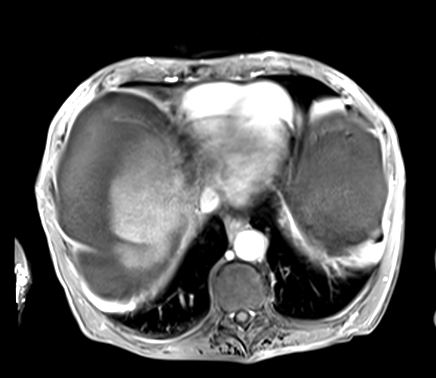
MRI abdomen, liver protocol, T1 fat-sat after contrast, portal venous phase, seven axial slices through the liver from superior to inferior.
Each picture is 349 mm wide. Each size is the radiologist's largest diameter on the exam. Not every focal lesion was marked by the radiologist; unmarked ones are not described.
Image 1
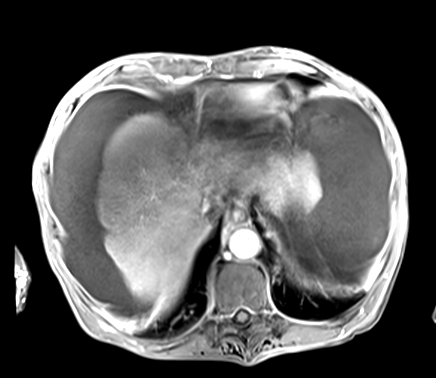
Image 2
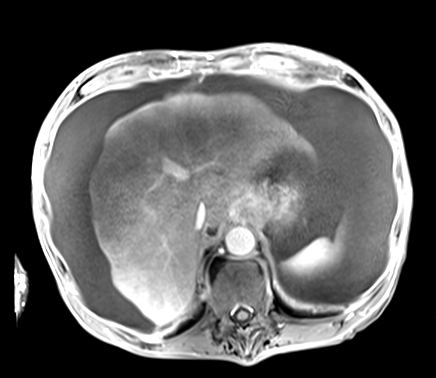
Image 3
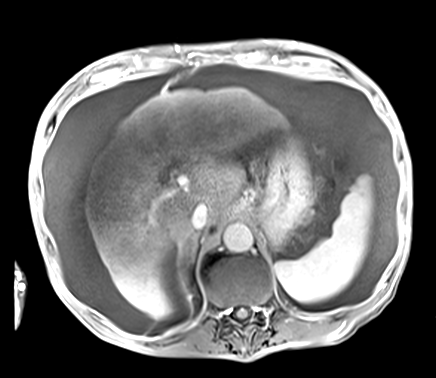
Image 4
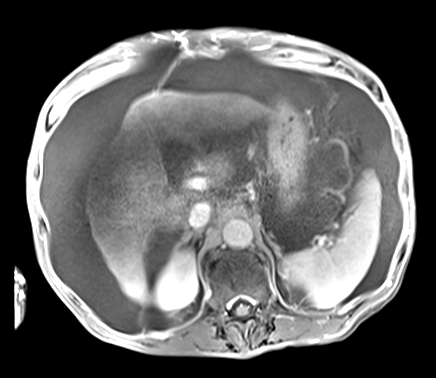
Image 5
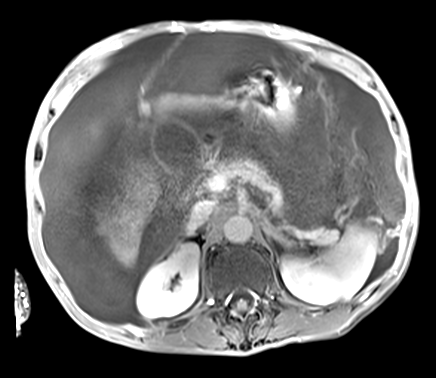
Image 6
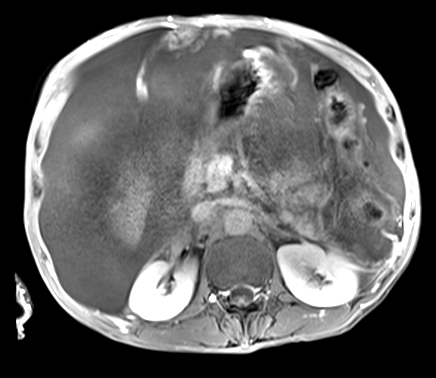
Image 7
{"impression": "No HCC was found on this exam. The liver is cirrhotic."}